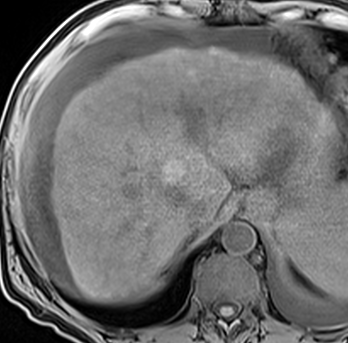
MRI abdomen, liver protocol with an extracellular gadolinium agent, one level of the liver on six sequences.
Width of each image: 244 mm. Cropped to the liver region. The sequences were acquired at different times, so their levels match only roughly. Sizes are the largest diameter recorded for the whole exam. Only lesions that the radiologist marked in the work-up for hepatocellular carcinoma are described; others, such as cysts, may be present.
Image 1: Pre-contrast T1 with fat suppression. A 24 mm segment 8 lesion has high signal on pre-contrast T1.
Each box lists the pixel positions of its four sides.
The 24 mm lesion in segment 8 lies within left=164, top=162, right=183, bottom=182.
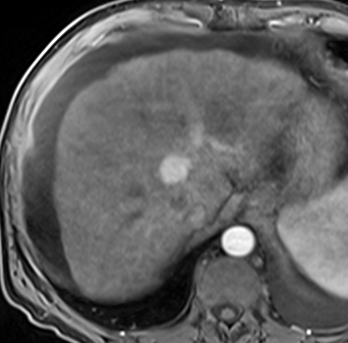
Image 2: First of three arterial acquisitions.
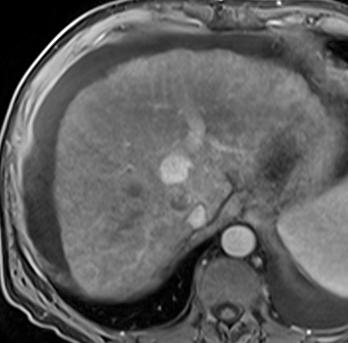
Image 3: Second of three arterial acquisitions.
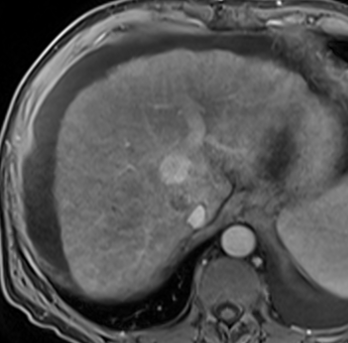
Image 4: Third of three arterial acquisitions. The 24 mm lesion in segment 8 is brighter than the liver in the arterial phase. Position of the 24 mm lesion in segment 8: left=161, top=156, right=190, bottom=183.
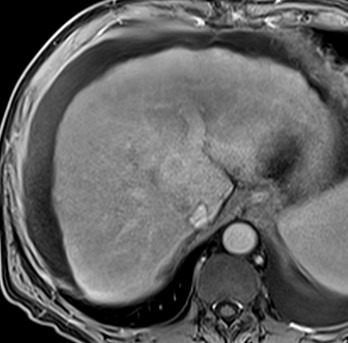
Image 5: Fat-suppressed T1, portal venous phase. The 24 mm lesion in segment 8 has nearly the same signal as the liver in the portal venous phase and is bordered by an enhancing capsule. Position of the 24 mm lesion in segment 8: left=162, top=155, right=187, bottom=183.
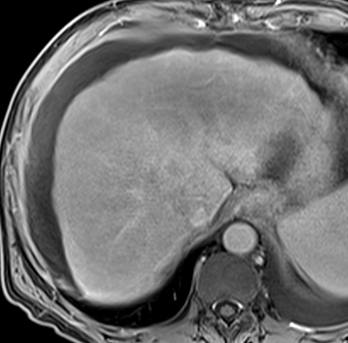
Image 6: Fat-suppressed T1, delayed phase. The 24 mm lesion in segment 8 shows subtle washout in the delayed phase. Bounding box of the 24 mm lesion in segment 8: left=164, top=152, right=192, bottom=176.
Conclusion: 24 mm lesion in segment 8. LR-5, definitely HCC. Biopsy showed hepatocellular carcinoma. Also in view: a 28 mm segment 8 lesion (LR-5, biopsy-proven HCC).